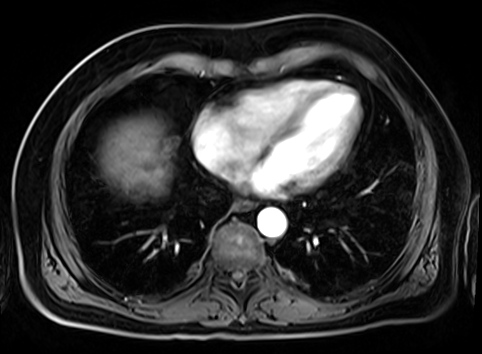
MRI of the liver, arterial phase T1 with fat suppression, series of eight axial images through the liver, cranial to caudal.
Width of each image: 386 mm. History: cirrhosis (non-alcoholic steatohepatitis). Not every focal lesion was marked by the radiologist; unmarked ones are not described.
(1/8)
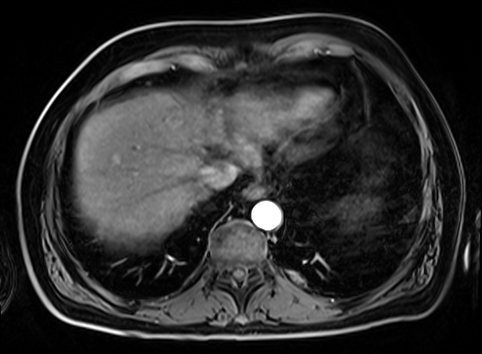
(2/8) A 9 mm segment 8 lesion is hyperintense in the arterial phase. A 12 mm segment 4 lesion shows faint arterial phase hyperenhancement.
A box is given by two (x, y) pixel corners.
Bounding box of the lesion in segment 8: (113, 154)-(120, 164). Bounding box of the lesion in segment 4: (167, 113)-(182, 128).
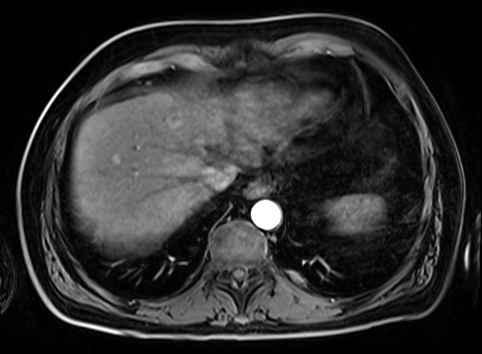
(3/8) The lesion in segment 8 is seen again. Bounding box of the lesion in segment 8: (113, 154)-(120, 164). The lesion in segment 4 is seen again. Bounding box of the lesion in segment 4: (167, 112)-(181, 127).
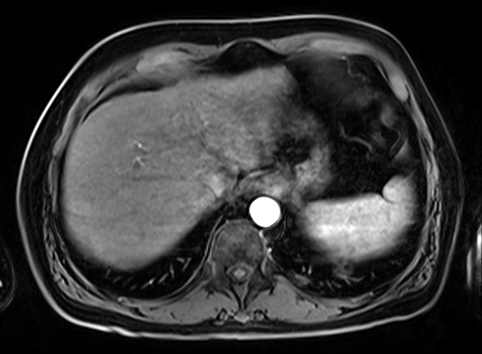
(4/8)
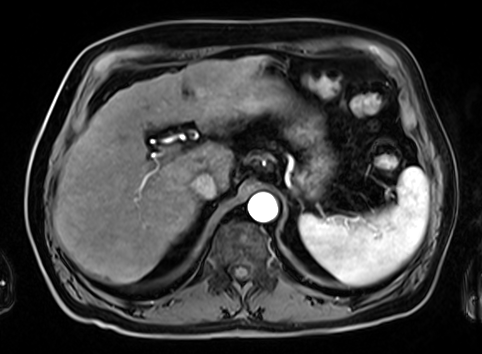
(5/8) A 10 mm lesion in segment 3 is hyperenhancing in the arterial phase. Bounding box of the lesion in segment 3: (196, 88)-(205, 98).
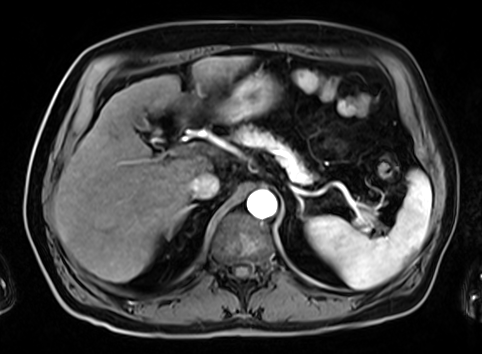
(6/8)
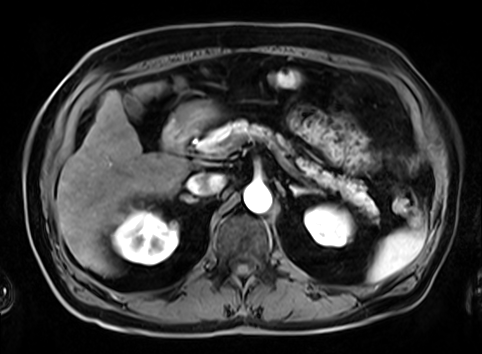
(7/8)
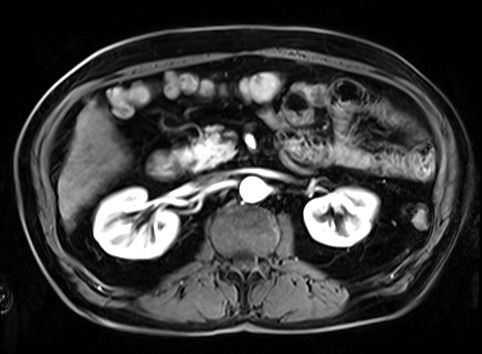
(8/8)
- Impression: Marked on the whole exam (three): 9 mm segment 8 lesion, LR-3, presumed dysplastic nodule; lesion of 10 mm in segment 3, LR-5, HCC by imaging; 12 mm lesion in segment 4, LR-5, HCC by imaging. Recorded pattern: multiple tumors; Barcelona criteria: early stage. The radiologist recorded extensive cirrhotic distortion, a nodular contour and varices as a sign of portal hypertension.